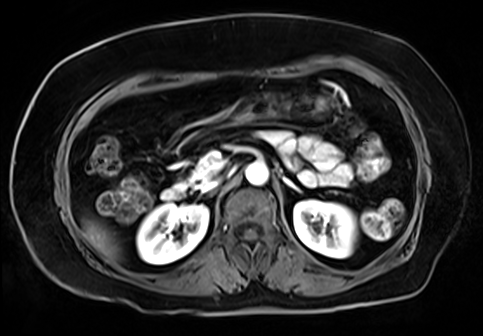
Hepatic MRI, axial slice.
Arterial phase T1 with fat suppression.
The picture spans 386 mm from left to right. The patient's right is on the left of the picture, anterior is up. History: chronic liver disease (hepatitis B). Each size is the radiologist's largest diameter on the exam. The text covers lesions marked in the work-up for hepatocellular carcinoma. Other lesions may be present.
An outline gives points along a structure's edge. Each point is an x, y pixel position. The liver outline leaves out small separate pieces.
The outline of the liver runs through 83,219 90,219 93,222 102,224 112,232 119,246 119,259 110,256 87,235.